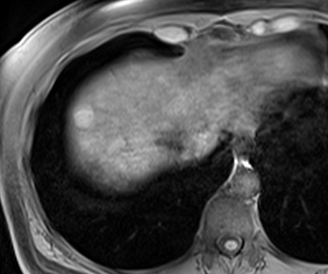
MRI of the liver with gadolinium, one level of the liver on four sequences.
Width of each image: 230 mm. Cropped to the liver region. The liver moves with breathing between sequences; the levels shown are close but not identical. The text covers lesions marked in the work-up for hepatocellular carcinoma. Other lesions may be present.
1. Fat-suppressed T1 before contrast. A 16 mm nodule in segment 8 is hyperintense on pre-contrast T1.
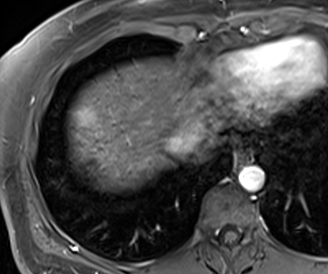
2. T1 fat-sat after contrast, arterial phase. The nodule is hyperenhancing in the arterial phase.
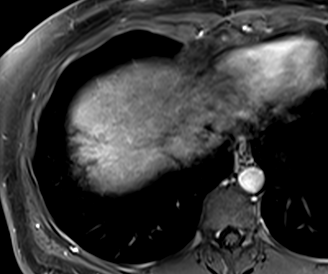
3. T1 fat-sat after contrast, portal venous phase. The nodule cannot be told from the liver in the portal venous phase.
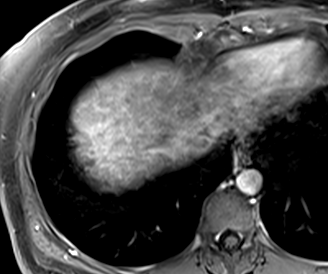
4. T1 fat-sat after contrast, delayed phase. The nodule has nearly the same signal as the liver in the delayed phase and has no enhancing capsule.
- Findings: Washout in the delayed phase was recorded for this lesion and is subtle at most on these images.
- Impression: 16 mm segment 8 nodule. Major features: arterial phase hyperenhancement and washout. LI-RADS category LR-5 (definitely HCC). HCC by imaging criteria.